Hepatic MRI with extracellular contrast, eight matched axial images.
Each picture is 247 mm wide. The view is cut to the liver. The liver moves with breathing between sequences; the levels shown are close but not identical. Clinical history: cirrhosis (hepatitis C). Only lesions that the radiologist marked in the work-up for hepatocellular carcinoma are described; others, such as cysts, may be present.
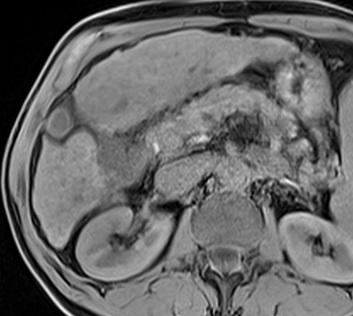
Image 1 of 8: Unenhanced T1 fat-sat. A 29 mm lesion in segment 5 is about isointense to the liver on pre-contrast T1.
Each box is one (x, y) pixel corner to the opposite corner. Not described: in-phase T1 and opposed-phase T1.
Position of the lesion: (67, 133) to (95, 163).
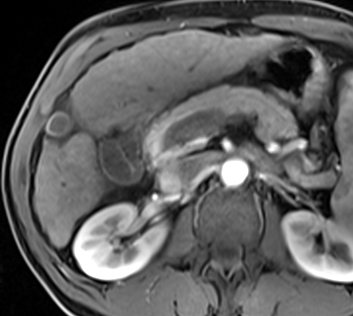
Image 2 of 8: Arterial phase T1 with fat suppression. The lesion is hyperintense in the arterial phase. The lesion lies within (66, 134) to (96, 166).
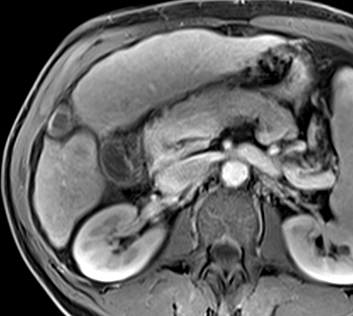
Image 3 of 8: Portal venous phase T1 with fat suppression. The lesion is partly darker than the liver in the portal venous phase (subtle washout) and has an enhancing capsule. Bounding box of the lesion: (62, 135) to (93, 171).
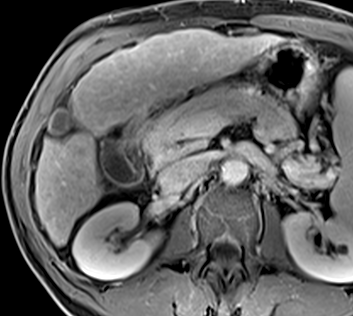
Image 4 of 8: Delayed phase T1 with fat suppression. The lesion is about isointense to the liver in the delayed phase. Bounding box of the lesion: (64, 134) to (93, 163).
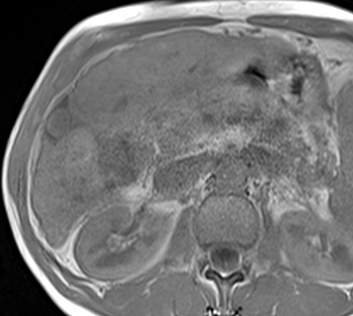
Image 5 of 8: T1 in-phase.
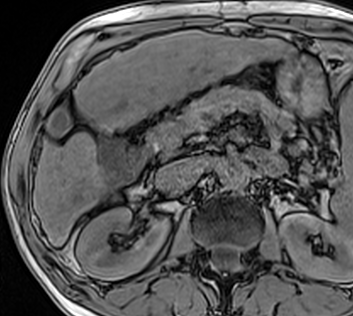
Image 6 of 8: T1 out-of-phase.
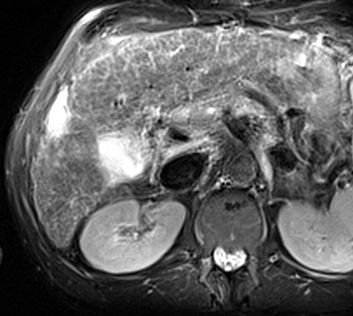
Image 7 of 8: T2 with fat suppression. The lesion is slightly brighter than the liver on T2. The lesion lies within (64, 137) to (93, 164).
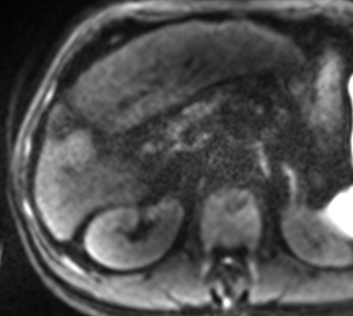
Image 8 of 8: DWI at high b-value (b = 800). The lesion is brighter than the liver on high b-value diffusion. Position of the lesion: (66, 130) to (91, 161).
Summary: Lesion of 29 mm in segment 5. LI-RADS category LR-5 (definitely HCC). Biopsy showed well differentiated hepatocellular carcinoma.